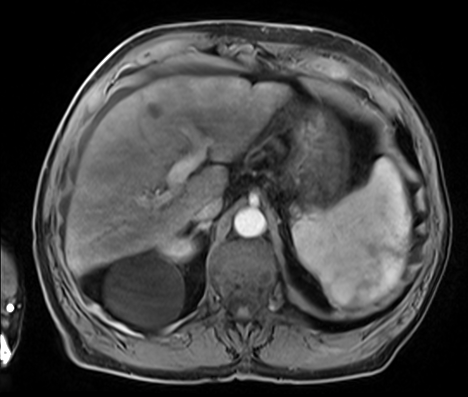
MRI abdomen, liver protocol, axial image.
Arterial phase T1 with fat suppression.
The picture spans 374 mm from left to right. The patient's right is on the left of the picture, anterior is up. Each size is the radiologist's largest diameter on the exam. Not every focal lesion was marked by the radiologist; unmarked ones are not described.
- Impression: This patient had no HCC. The liver is cirrhotic.